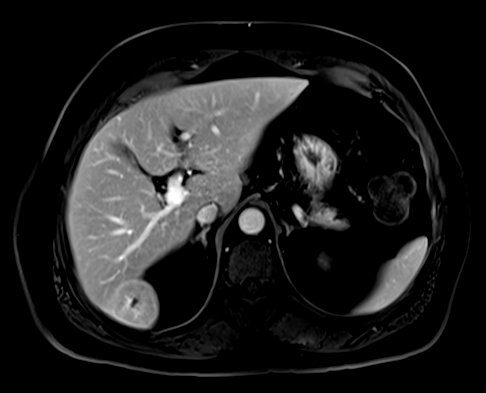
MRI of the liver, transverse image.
Fat-suppressed T1, delayed phase.
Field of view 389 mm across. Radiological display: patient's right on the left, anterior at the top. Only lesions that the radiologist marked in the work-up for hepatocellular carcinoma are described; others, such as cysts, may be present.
There is a 50 mm mass in segments VI and VII. It does not wash out in the delayed phase and is bordered by an enhancing capsule.